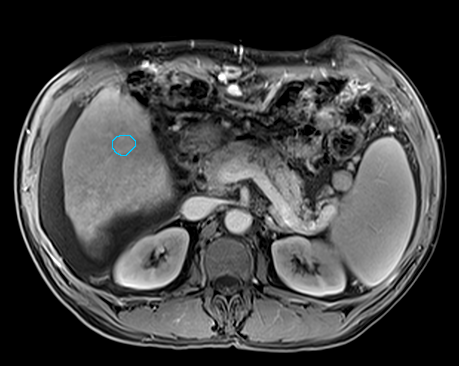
Liver MRI, transverse image.
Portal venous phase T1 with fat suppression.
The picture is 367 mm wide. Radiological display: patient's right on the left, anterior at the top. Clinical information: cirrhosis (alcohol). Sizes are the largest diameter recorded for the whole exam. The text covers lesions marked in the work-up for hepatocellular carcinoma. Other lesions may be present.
A 1.8 cm segment 5 observation is seen. It has nearly the same signal as the liver in the portal venous phase. An enhancing capsule in the portal venous phase was recorded for this lesion. Washout in the portal venous phase was recorded for this lesion and is subtle at most on this image.
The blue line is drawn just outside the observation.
Reading of the full exam: LR-5 (definitely HCC). Diagnosed as hepatocellular carcinoma on imaging.